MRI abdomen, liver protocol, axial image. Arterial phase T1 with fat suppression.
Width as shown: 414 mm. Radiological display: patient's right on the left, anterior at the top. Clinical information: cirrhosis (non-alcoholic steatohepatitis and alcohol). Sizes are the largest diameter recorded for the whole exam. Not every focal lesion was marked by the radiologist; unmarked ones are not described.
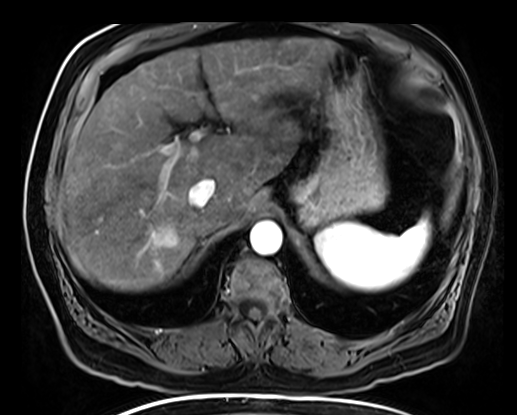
Description: A 28 mm lesion in segment 7 is seen. It enhances more than the liver in the arterial phase.